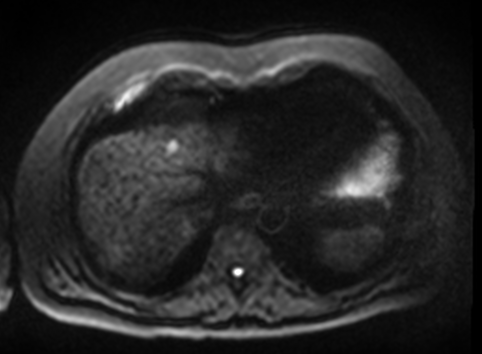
Hepatic MRI, axial slice.
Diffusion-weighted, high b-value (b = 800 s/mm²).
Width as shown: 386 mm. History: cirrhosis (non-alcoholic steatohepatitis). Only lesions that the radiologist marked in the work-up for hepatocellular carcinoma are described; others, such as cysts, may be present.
FINDINGS: A 12 mm segment 4 lesion is seen. It has high signal on high b-value diffusion.
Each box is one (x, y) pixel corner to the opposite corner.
Bounding box of the lesion: (167, 140) to (177, 154).
IMPRESSION: On the whole exam it was read as LI-RADS LR-5. HCC by imaging criteria.